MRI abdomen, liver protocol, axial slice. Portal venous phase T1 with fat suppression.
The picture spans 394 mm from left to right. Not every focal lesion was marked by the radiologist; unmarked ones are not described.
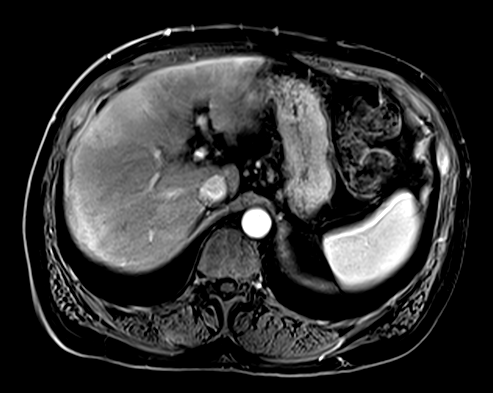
- Findings: There is a 3.5 cm lesion in segment 8. It is brighter than the liver in the portal venous phase and shows no capsule. Washout in the portal venous phase was recorded for this lesion but is not obvious on this image.
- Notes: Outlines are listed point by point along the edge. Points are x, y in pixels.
- Position: Outline of the lesion: (102, 113) (115, 113) (120, 118) (120, 141) (108, 148) (96, 148) (94, 146) (89, 146) (85, 143) (82, 143) (80, 140) (85, 135) (89, 125).
- Impression: With all sequences, the radiologist's category is LR-5, definitely HCC. Biopsy showed well differentiated hepatocellular carcinoma.